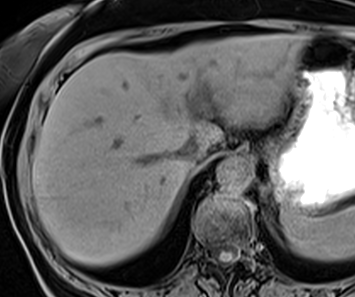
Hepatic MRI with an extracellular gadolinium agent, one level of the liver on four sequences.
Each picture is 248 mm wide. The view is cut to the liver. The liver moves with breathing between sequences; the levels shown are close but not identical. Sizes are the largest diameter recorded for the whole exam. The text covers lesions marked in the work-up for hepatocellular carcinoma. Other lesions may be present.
Image 1: Pre-contrast T1 with fat suppression.
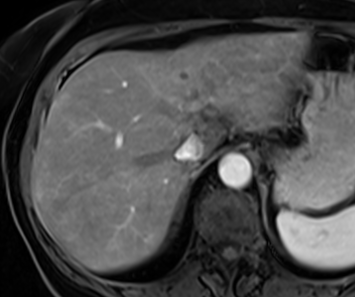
Image 2: Arterial phase T1 with fat suppression.
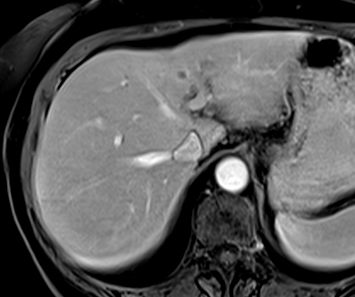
Image 3: Fat-suppressed T1, portal venous phase.
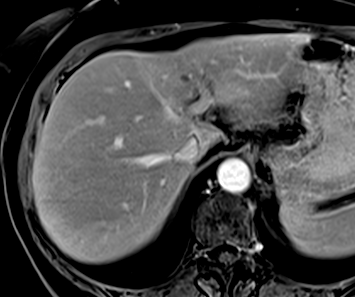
Image 4: Delayed phase T1 with fat suppression.
- Impression: No HCC was found on this exam. Known cirrhosis.